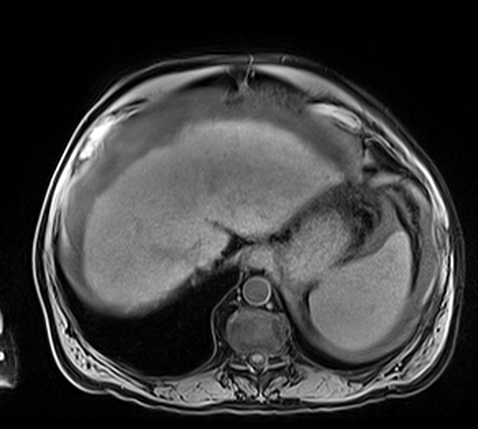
MRI abdomen, liver protocol, transverse image.
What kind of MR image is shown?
Fat-suppressed T1 before contrast.
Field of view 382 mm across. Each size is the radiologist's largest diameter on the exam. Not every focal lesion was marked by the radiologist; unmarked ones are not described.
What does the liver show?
1.5 cm segment VII lesion. It is about isointense to the liver on pre-contrast T1. It is cut away from its widest part here.
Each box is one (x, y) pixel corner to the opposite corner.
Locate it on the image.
The lesion lies within (136, 248) to (144, 260).
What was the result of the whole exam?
With all sequences, the radiologist's category is LI-RADS LR-5. Biopsy showed moderately differentiated hepatocellular carcinoma.